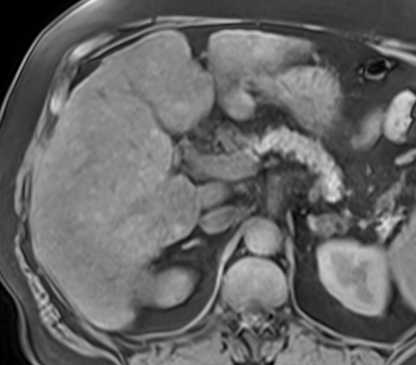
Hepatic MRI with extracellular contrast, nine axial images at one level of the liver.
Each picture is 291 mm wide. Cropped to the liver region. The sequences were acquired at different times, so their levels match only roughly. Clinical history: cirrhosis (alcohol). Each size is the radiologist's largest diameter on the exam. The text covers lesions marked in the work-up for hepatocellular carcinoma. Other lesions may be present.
Image 1 of 9: Unenhanced T1 fat-sat. A 25 mm observation in segment 3 is hyperintense on pre-contrast T1.
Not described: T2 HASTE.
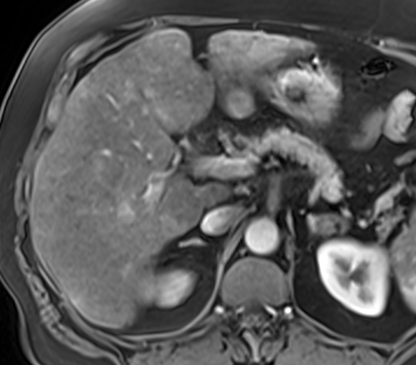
Image 2 of 9: Fat-suppressed T1, arterial phase. The observation in segment 3 enhances more than the liver in the arterial phase.
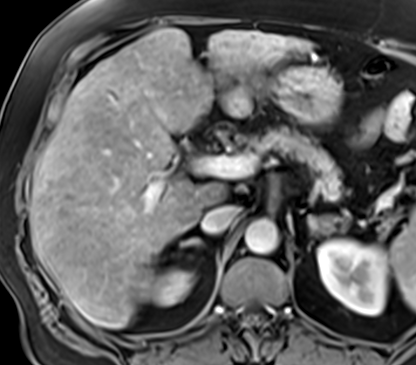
Image 3 of 9: Portal venous phase T1 with fat suppression. The observation in segment 3 is brighter than the liver in the portal venous phase.
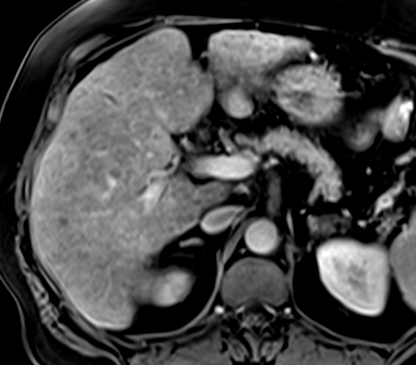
Image 4 of 9: T1 fat-sat after contrast, delayed phase. The observation in segment 3 is brighter than the liver in the delayed phase.
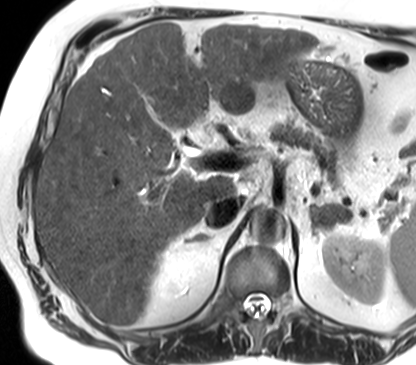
Image 5 of 9: T2 HASTE.
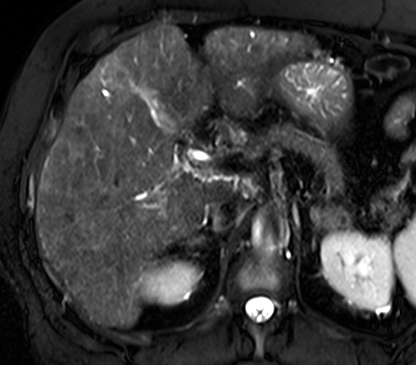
Image 6 of 9: Fat-suppressed T2. The observation in segment 3 is visible on T2.
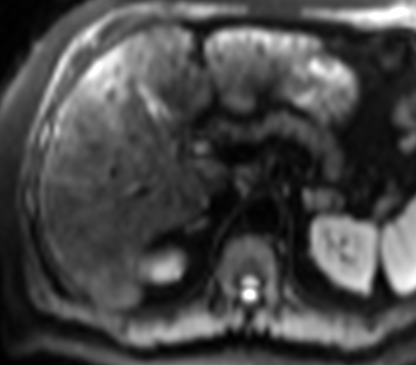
Image 7 of 9: Diffusion-weighted, low b-value, b50.
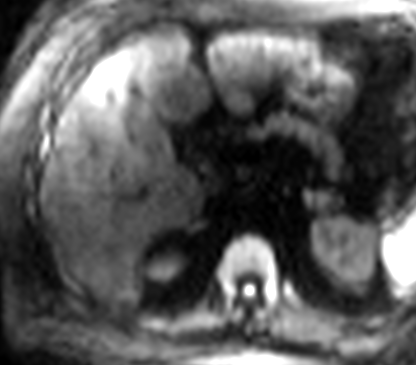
Image 8 of 9: DWI at high b-value (b = 800). The observation in segment 3 has nearly the same signal as the liver on high b-value diffusion.
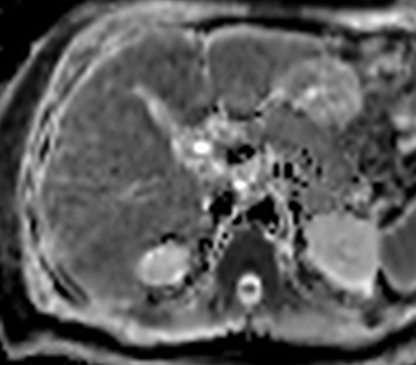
Image 9 of 9: Apparent diffusion coefficient map. The observation in segment 3 is bright on the ADC map.
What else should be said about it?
The radiologist also recorded an enhancing capsule. Washout was recorded for this lesion but is not obvious on these images.
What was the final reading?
25 mm segment 3 observation. Further features on the exam: fat in the lesion. LR-5, definitely HCC. HCC by imaging criteria. A further 17 mm segment 6 observation is also in view (LR-5, HCC by imaging).